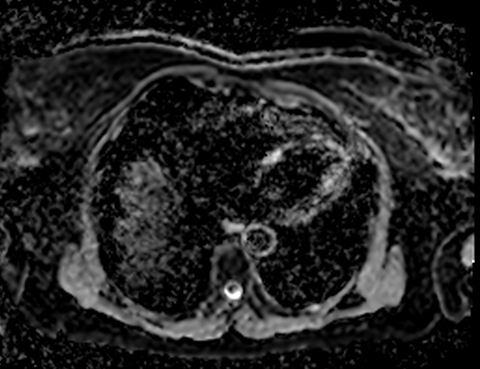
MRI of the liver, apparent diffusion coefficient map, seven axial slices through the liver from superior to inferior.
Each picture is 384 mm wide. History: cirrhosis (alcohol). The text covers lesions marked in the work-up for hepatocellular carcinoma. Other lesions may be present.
1.
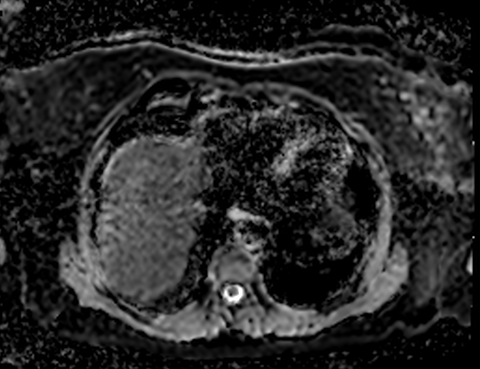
2.
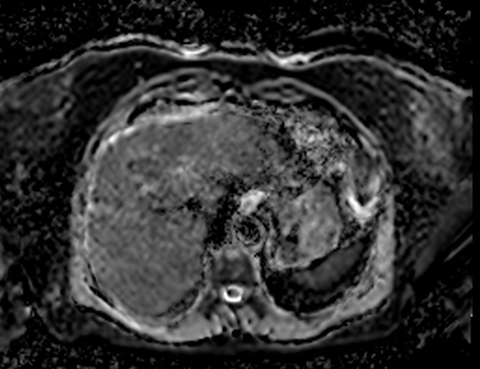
3.
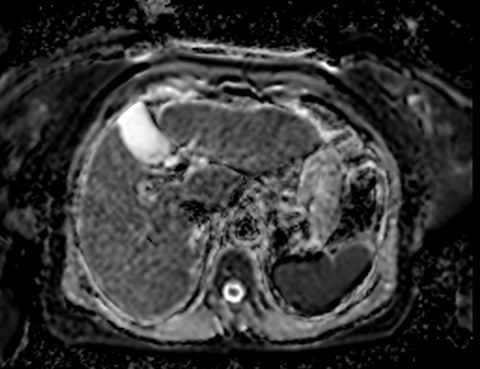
4.
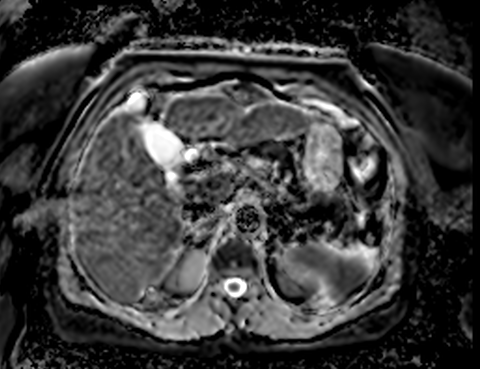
5.
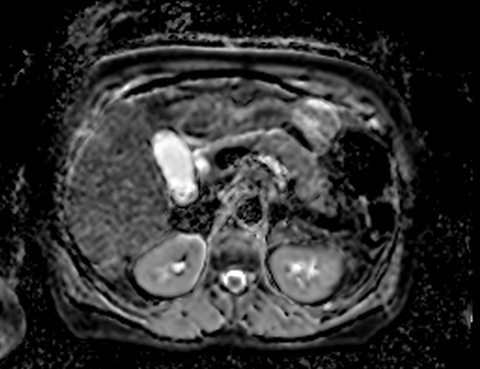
6.
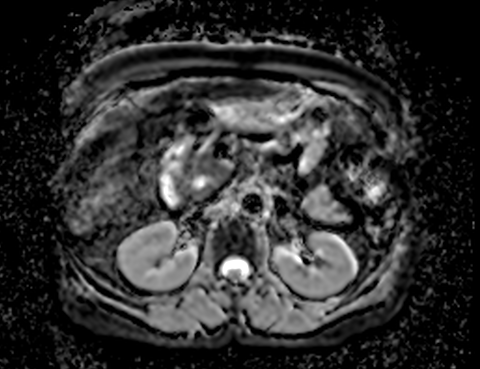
7.
No hepatocellular carcinoma was diagnosed in this patient.